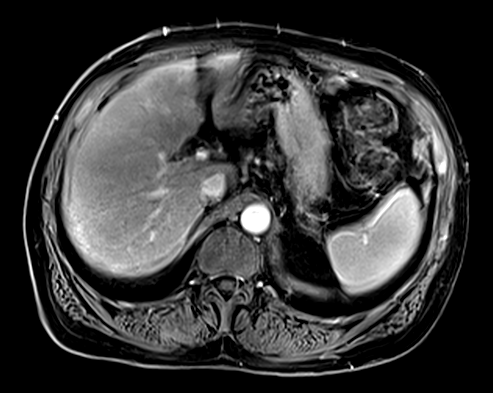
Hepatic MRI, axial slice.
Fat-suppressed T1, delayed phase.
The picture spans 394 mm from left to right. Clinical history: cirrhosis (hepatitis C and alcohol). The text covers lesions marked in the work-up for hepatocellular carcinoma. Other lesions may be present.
Findings: 3.5 cm lesion in segment VIII. It is about isointense to the liver in the delayed phase and shows no capsule. This slice passes off its center. The radiologist also recorded washout in the delayed phase, which is at most subtle on this image.
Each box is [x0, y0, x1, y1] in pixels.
Bounding box of the lesion: [91, 121, 110, 138].